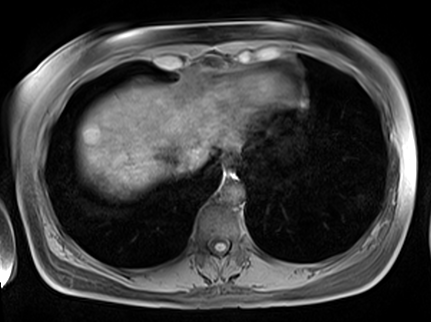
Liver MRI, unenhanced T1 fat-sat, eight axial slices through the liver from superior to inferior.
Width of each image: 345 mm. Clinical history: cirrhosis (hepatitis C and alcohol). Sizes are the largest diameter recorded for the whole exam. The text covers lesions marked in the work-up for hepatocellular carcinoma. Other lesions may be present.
1. A 16 mm observation in segment VIII is brighter than the liver on pre-contrast T1.
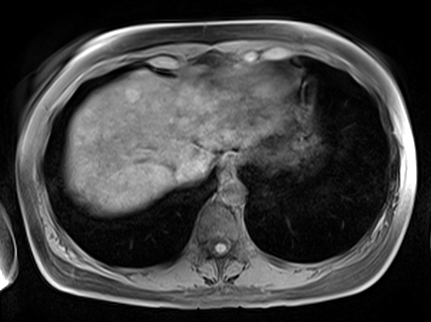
2. An observation of 12 mm in segment IV is hyperintense on pre-contrast T1.
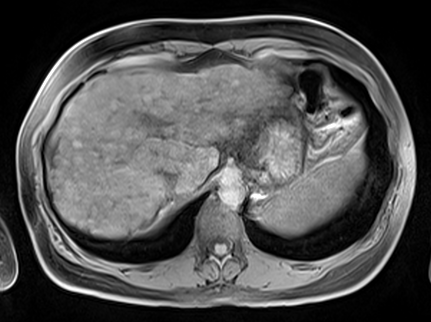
3.
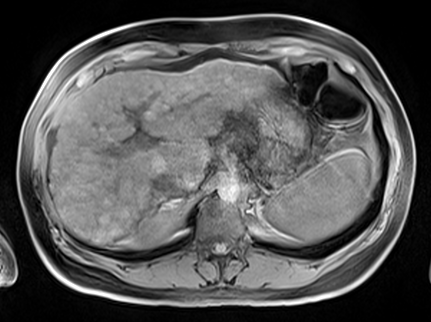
4.
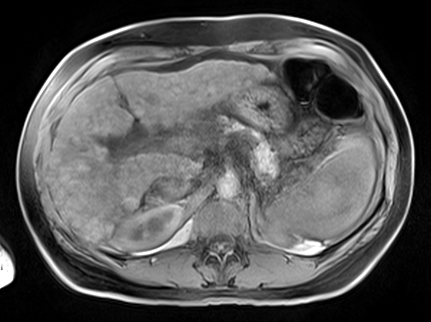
5.
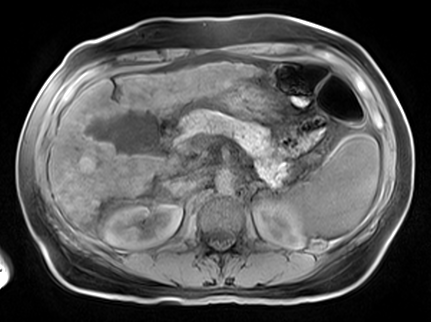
6. A 16 mm segment V observation is hyperintense on pre-contrast T1.
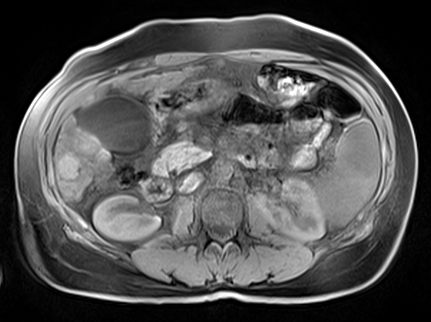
7. A 21 mm segment VI observation has high signal on pre-contrast T1.
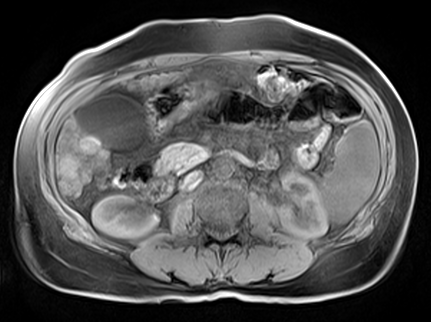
8. The 21 mm observation in segment VI is seen again. An 18 mm observation in segment VI has high signal on pre-contrast T1.
Marked on the whole exam (five): observation of 18 mm in segment VI, LR-5, HCC by imaging; 16 mm observation in segment V, LR-3, presumed dysplastic nodule; 16 mm observation in segment VIII, LR-5, HCC by imaging; 12 mm observation in segment IV, LR-3, presumed dysplastic nodule; 21 mm observation in segment VI, LR-5, HCC by imaging. Recorded pattern: multiple tumors; Barcelona criteria: early stage. Background liver as recorded for the exam: extensive cirrhotic distortion and a nodular contour.